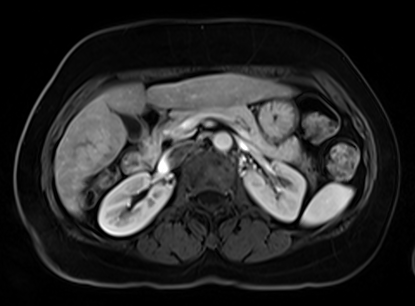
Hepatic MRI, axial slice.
T1 fat-sat after contrast, arterial phase.
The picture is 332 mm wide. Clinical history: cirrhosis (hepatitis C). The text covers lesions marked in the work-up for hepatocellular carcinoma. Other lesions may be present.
- Findings: This image shows a lesion of 4.7 cm in segment 5. It shows arterial phase hyperenhancement. This slice passes off its center.
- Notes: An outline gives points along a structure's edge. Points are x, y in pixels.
- Position: The outline of the lesion runs through (93, 129) (109, 130) (115, 138) (117, 146) (114, 151) (98, 167) (85, 169) (76, 159) (77, 143) (81, 135).
- Impression: With all sequences, the radiologist's category is LI-RADS LR-5. Biopsy showed well differentiated hepatocellular carcinoma.